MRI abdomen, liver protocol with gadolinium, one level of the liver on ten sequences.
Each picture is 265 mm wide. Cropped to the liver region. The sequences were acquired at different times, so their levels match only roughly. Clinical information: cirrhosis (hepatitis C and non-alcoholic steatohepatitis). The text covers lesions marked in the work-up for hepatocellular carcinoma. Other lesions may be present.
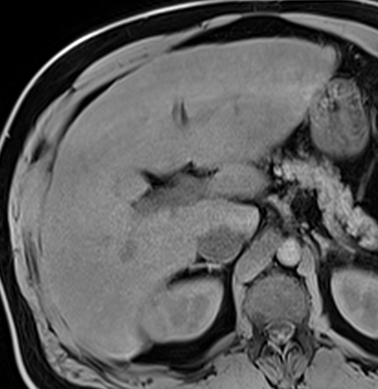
Image 1 of 10: Pre-contrast T1 with fat suppression.
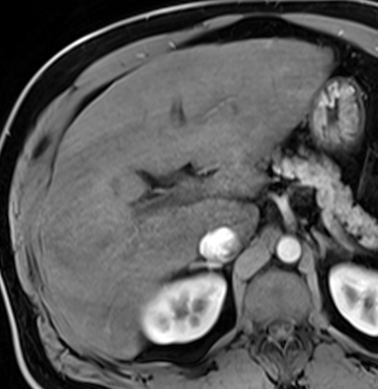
Image 2 of 10: First of three arterial acquisitions.
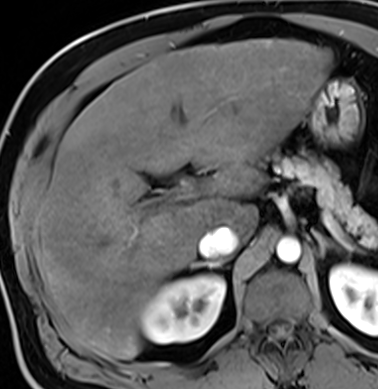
Image 3 of 10: Arterial phase, second of three in one breath-hold.
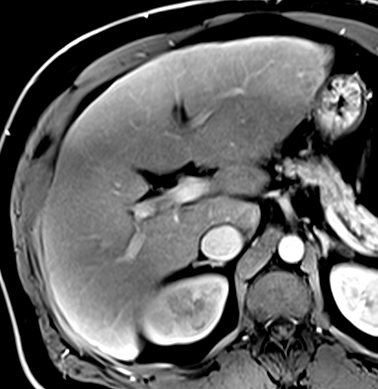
Image 4 of 10: T1 fat-sat after contrast, portal venous phase.
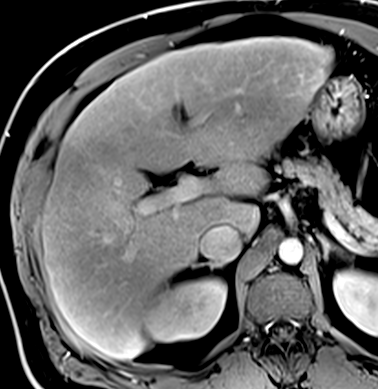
Image 5 of 10: T1 fat-sat after contrast, delayed phase.
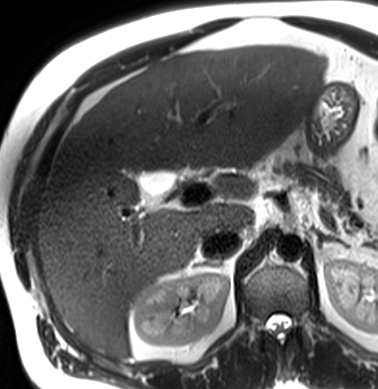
Image 6 of 10: Single-shot T2 without fat suppression.
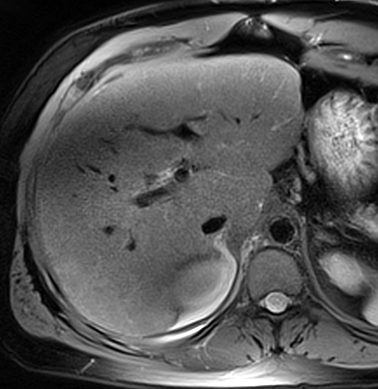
Image 7 of 10: Fat-suppressed T2.
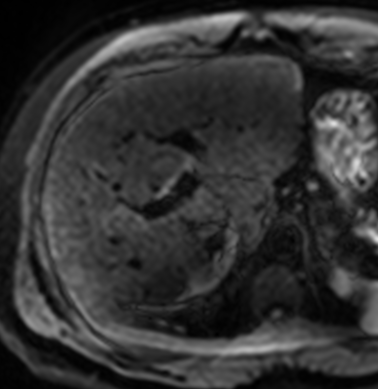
Image 8 of 10: DWI at low b-value (b = 50 s/mm²).
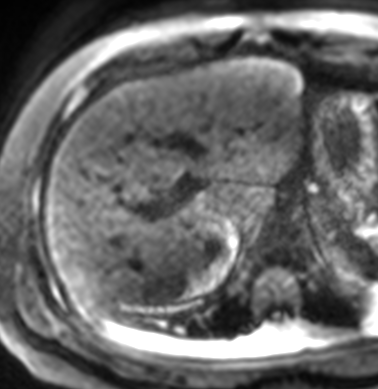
Image 9 of 10: Diffusion-weighted, high b-value, b800.
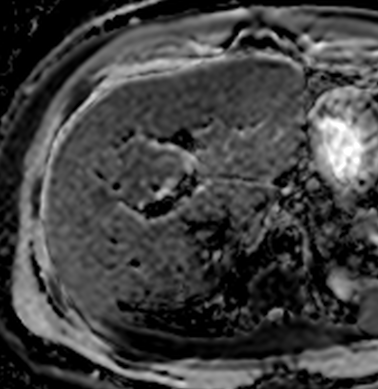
Image 10 of 10: Apparent diffusion coefficient map.
{"impression": "No hepatocellular carcinoma was diagnosed in this patient."}